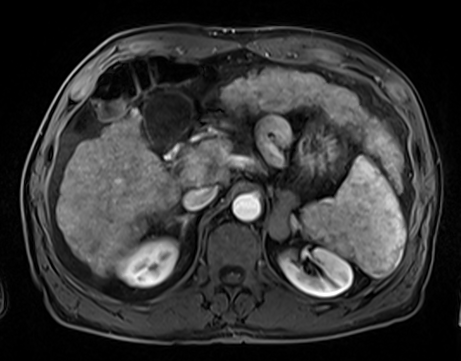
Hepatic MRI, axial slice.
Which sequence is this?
T1 fat-sat after contrast, arterial phase.
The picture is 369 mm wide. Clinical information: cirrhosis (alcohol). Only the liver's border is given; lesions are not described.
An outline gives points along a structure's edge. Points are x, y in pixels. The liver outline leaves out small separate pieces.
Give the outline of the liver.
The liver's border passes through 135,110 139,114 138,133 141,145 146,151 156,157 167,174 175,180 178,178 177,177 182,169 181,167 172,168 176,162 206,141 227,141 229,145 226,151 227,161 223,166 227,182 225,184 220,181 210,181 199,185 180,185 179,196 176,203 169,208 161,208 153,212 143,214 140,218 143,223 143,229 138,237 126,249 122,258 110,266 107,273 100,274 88,261 80,257 72,248 69,243 68,235 57,222 56,210 63,195 68,165 80,144 83,141 98,139 101,136 102,130 113,123 129,120 133,116 133,112. A separate part of the liver in this plane: 268,69 285,70 294,74 316,75 329,86 342,88 351,92 356,97 359,107 370,120 387,130 395,139 401,158 401,170 399,174 401,191 399,191 393,176 384,165 381,156 379,154 365,151 364,142 367,133 360,127 358,129 359,138 356,140 346,125 339,123 321,103 295,101 282,109 266,108 258,104 257,110 254,112 250,111 243,101 231,106 221,99 226,89 233,84 241,79 252,80.